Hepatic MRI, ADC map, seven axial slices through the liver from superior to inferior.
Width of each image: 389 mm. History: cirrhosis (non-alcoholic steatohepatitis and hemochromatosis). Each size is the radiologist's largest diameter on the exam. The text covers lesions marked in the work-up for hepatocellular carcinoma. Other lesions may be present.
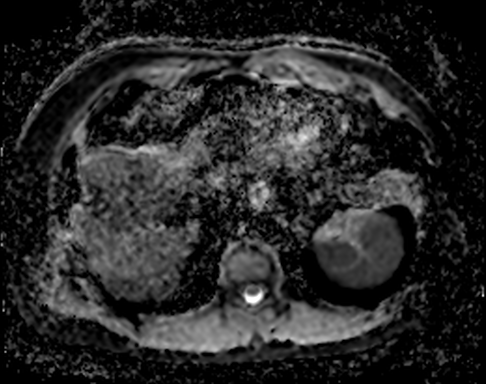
Image 1 of 7
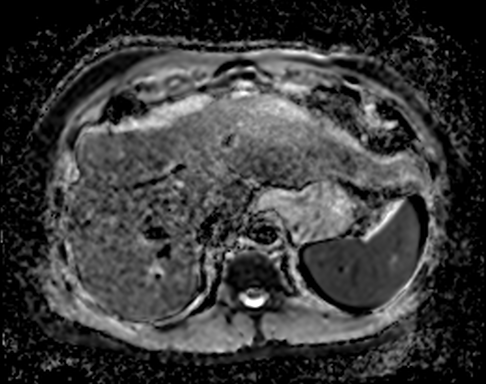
Image 2 of 7
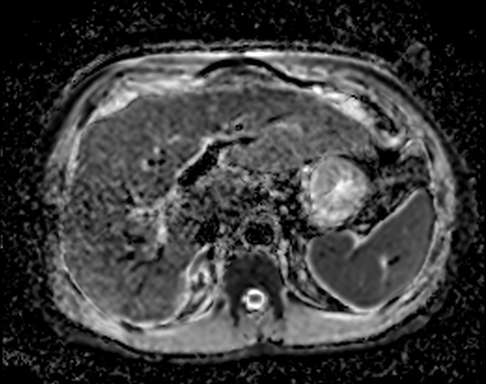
Image 3 of 7
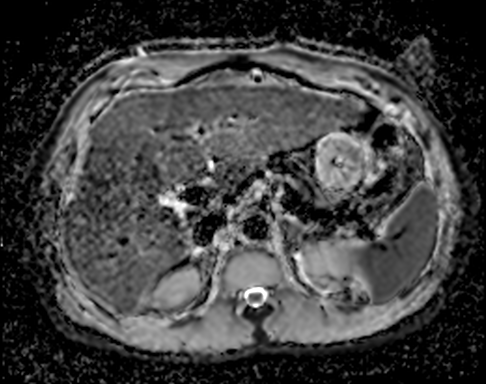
Image 4 of 7
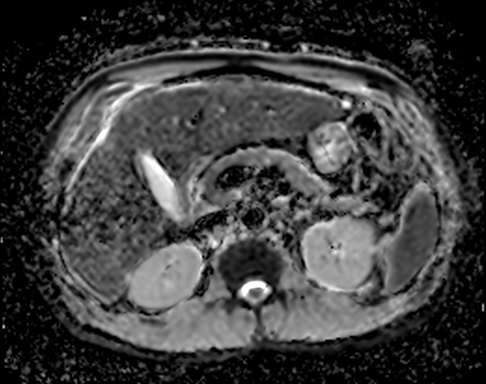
Image 5 of 7
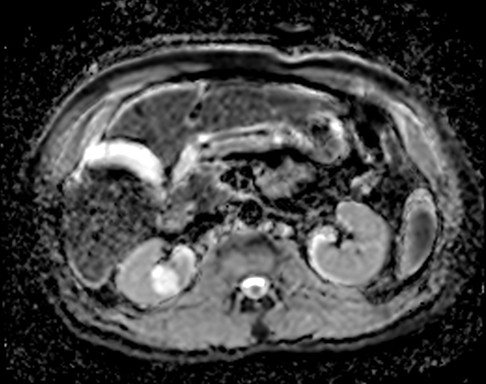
Image 6 of 7
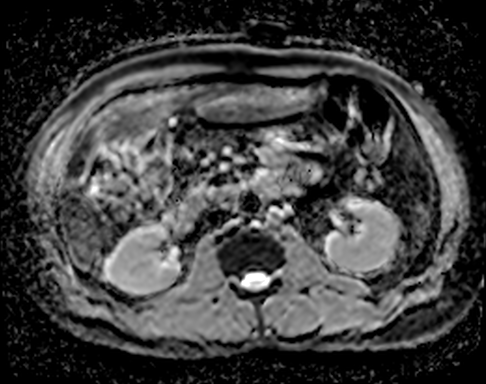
Image 7 of 7
{"impression": "No hepatocellular carcinoma was diagnosed in this patient."}